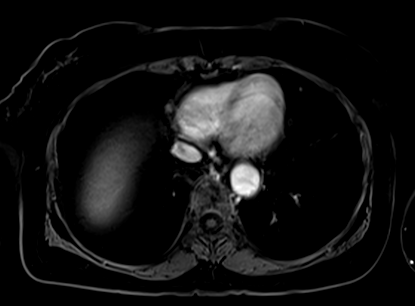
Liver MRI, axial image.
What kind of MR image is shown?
Fat-suppressed T1, portal venous phase.
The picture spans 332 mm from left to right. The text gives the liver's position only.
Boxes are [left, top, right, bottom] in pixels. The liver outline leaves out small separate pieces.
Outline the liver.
Bounding box of the liver: [80, 130, 143, 230].